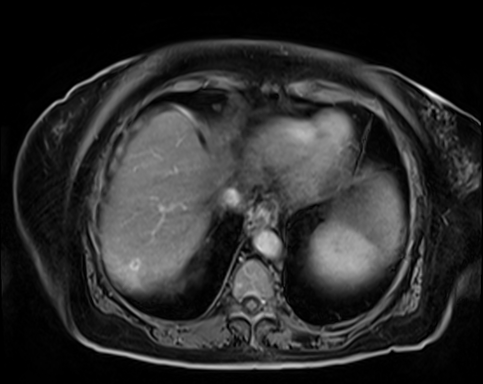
Hepatic MRI, axial image.
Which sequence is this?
Arterial phase T1 with fat suppression.
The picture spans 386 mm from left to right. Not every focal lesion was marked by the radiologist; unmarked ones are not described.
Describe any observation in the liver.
There is a 12 mm lesion in segment VII. It shows arterial phase hyperenhancement.
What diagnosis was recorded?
With all sequences, the radiologist's category is LR-4 (probably HCC). Recorded as a presumed dysplastic nodule; not diagnosed as HCC.